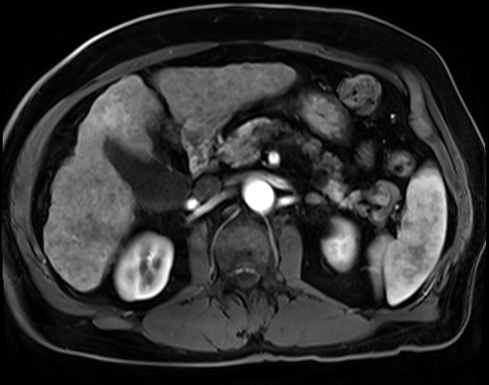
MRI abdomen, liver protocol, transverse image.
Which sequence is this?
T1 fat-sat after contrast, arterial phase.
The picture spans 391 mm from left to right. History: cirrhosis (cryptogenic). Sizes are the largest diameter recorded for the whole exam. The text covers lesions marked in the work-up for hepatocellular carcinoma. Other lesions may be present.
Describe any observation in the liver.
45 mm segment 4 lesion. It shows arterial phase hyperenhancement. This slice passes off its center.
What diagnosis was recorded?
With all sequences, the radiologist's category is LI-RADS category LR-5 (definitely HCC). Diagnosed as hepatocellular carcinoma on imaging.